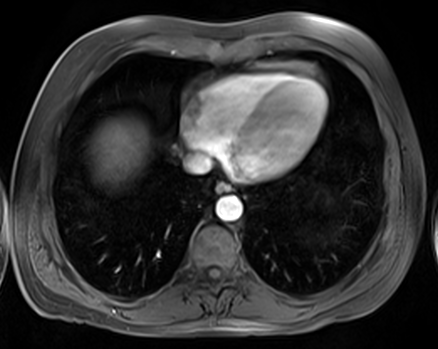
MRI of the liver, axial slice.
Fat-suppressed T1, arterial phase.
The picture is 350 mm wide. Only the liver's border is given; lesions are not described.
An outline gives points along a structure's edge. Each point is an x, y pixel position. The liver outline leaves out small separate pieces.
The outline of the liver runs through 132,117 141,119 148,129 147,159 145,163 122,184 114,187 108,187 97,178 94,170 94,153 96,150 97,136 102,128 110,122 118,119 130,119.